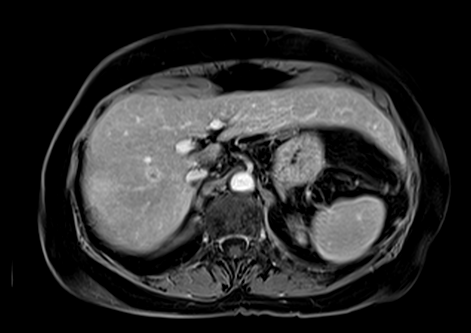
MRI abdomen, liver protocol, axial slice.
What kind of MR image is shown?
Delayed phase T1 with fat suppression.
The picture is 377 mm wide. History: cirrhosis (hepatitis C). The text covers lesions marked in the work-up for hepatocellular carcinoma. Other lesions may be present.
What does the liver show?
A nodule of 16 mm in segment 8 is seen. It shows no washout in the delayed phase and is bordered by an enhancing capsule.
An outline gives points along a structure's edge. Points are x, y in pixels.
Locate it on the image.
Outline of the nodule: 152,166 154,166 159,172 159,179 157,181 151,181 145,174 147,168.
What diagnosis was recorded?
Recorded diagnosis: HCC.